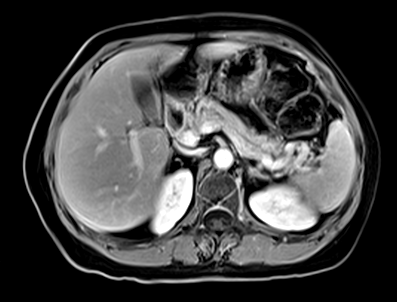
MRI of the liver, axial image.
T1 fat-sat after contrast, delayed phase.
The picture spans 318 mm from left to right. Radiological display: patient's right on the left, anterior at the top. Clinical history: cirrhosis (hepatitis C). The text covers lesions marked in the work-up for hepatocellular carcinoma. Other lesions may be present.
Findings: There is a 14 mm lesion in segment VI. It washes out in the delayed phase and has no enhancing capsule. It is cut away from its widest part here.
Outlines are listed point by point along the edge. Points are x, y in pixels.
Outline of the lesion: (114, 191) (119, 191) (120, 195) (116, 196).
Summary: With all sequences, the radiologist's category is LR-M, probably or definitely malignant, not specific for HCC. Tissue diagnosis: moderately differentiated HCC.